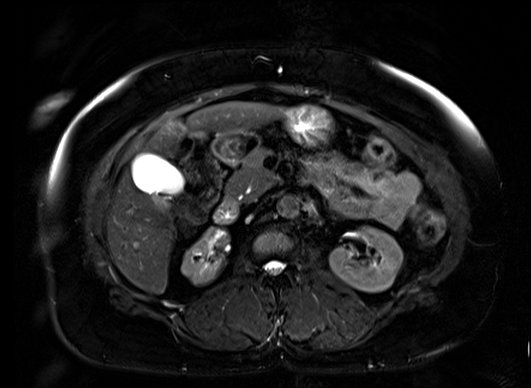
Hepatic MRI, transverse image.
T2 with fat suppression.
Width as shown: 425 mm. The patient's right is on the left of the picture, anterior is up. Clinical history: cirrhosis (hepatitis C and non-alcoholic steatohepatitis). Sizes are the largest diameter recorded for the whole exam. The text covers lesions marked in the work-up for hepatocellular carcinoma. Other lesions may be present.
{"findings": "There is an 18 mm segment V observation. It is slightly brighter than the liver on T2.",
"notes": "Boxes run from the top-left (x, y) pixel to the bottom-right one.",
"position": "Position of the observation: (153, 196) to (170, 209).", "impression": "On the whole exam it was read as LR-5, definitely HCC. Diagnosed as hepatocellular carcinoma on imaging."}